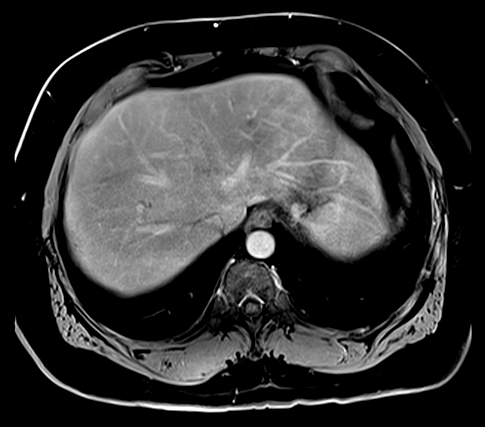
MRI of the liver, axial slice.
T1 fat-sat after contrast, delayed phase.
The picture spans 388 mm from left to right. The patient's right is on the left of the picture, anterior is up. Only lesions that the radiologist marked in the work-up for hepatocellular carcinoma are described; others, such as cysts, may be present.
Impression: No HCC was found on this exam. Known cirrhosis.